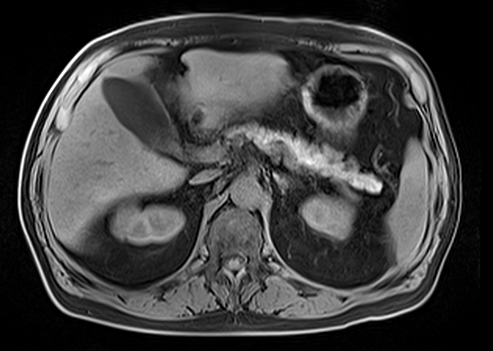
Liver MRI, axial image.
Fat-suppressed T1 before contrast.
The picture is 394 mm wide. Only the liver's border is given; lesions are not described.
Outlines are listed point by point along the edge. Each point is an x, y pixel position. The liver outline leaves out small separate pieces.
The liver's border passes through 129,55 147,55 148,59 152,61 152,64 148,65 137,76 112,76 105,79 101,84 103,100 109,107 110,113 115,120 126,129 136,141 164,158 182,165 187,170 187,173 179,184 174,187 168,189 141,190 114,203 103,213 87,218 81,227 75,246 62,239 52,229 46,217 46,196 44,194 44,185 46,183 47,171 60,141 63,140 69,126 69,121 85,94 97,81 100,73 108,63 115,58 127,57. A separate part of the liver in this plane: 185,51 206,51 213,52 215,54 230,55 232,57 238,57 246,54 277,55 287,63 288,68 288,73 284,79 284,91 279,95 276,95 274,98 266,101 197,101 187,95 184,95 175,83 175,76 185,69 185,62 180,54 180,52.